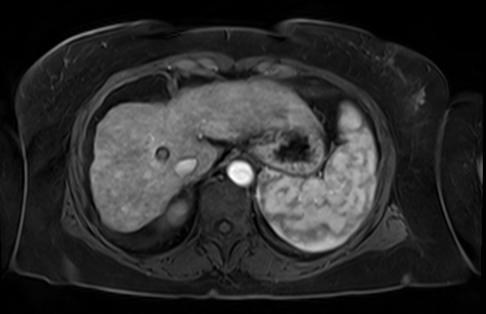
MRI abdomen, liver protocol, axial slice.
T1 fat-sat after contrast, arterial phase.
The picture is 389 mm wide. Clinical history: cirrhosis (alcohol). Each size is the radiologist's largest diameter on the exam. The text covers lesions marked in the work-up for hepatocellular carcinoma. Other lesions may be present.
Reading: There is an 11 mm segment 8 lesion. It shows arterial phase hyperenhancement. It is cut away from its widest part here.
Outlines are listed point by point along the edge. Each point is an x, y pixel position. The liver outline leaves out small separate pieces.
The outline of the lesion runs through 123,206 128,206 127,212 122,210.
Liver outline: 241,82 267,83 290,92 306,106 309,113 321,127 295,122 276,122 249,130 242,136 222,136 206,133 204,138 207,144 214,147 216,150 214,160 207,167 200,172 196,172 200,162 200,156 198,154 188,154 180,157 174,163 172,170 174,173 185,178 185,180 153,214 138,224 128,227 119,227 108,221 103,214 94,187 94,164 97,157 98,134 108,117 115,110 128,103 134,103 136,105 146,103 170,103 183,91 189,89 217,83.